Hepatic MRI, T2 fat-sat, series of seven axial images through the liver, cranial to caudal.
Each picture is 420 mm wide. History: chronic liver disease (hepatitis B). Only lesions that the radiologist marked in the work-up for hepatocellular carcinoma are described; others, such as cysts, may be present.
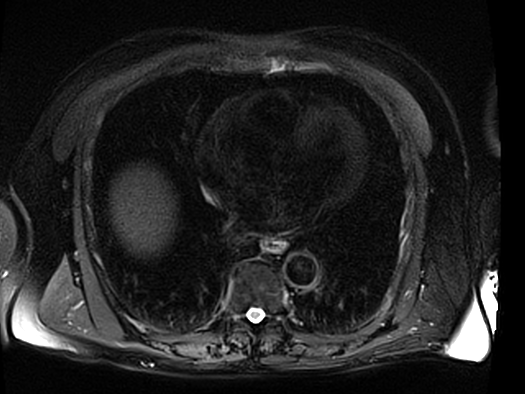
(1/7)
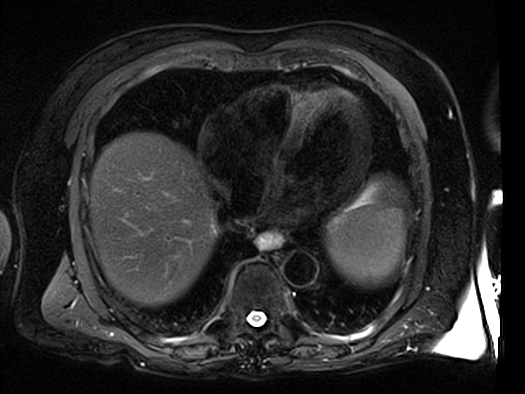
(2/7)
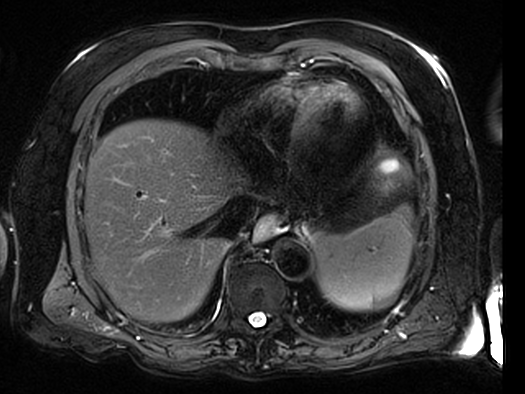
(3/7)
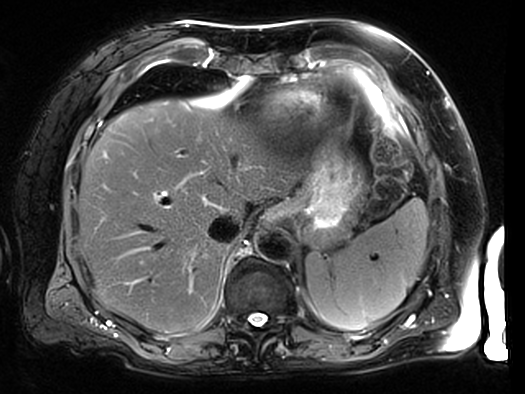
(4/7)
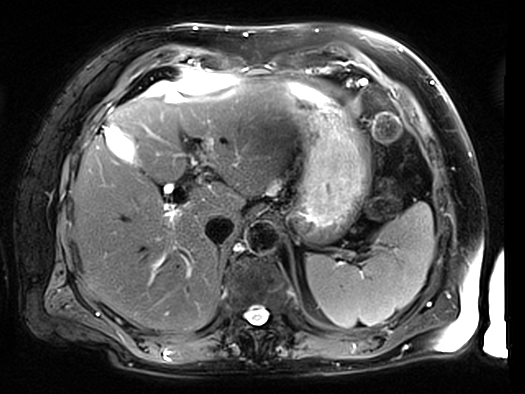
(5/7)
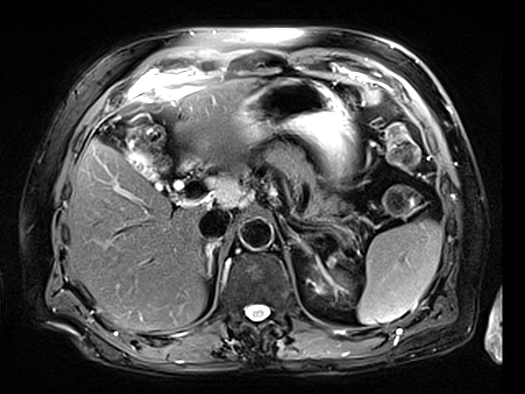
(6/7)
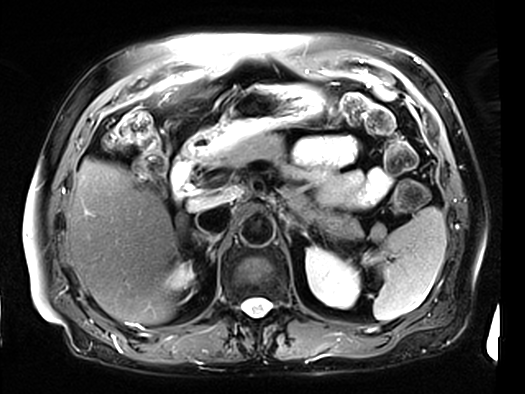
(7/7)
No HCC was found on this exam.